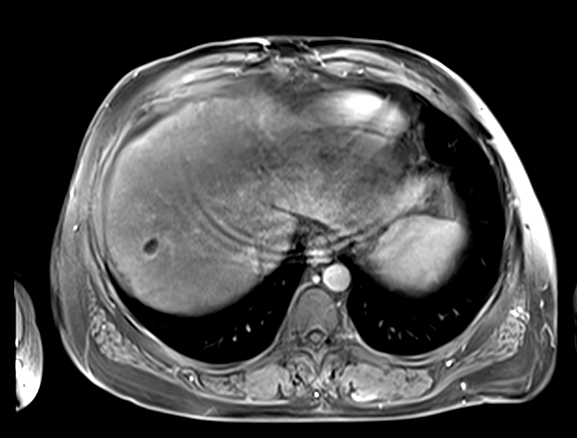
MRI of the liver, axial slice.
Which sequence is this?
Fat-suppressed T1, portal venous phase.
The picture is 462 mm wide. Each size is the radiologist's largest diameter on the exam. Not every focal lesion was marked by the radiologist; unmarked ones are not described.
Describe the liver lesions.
This patient had no HCC. Known cirrhosis.